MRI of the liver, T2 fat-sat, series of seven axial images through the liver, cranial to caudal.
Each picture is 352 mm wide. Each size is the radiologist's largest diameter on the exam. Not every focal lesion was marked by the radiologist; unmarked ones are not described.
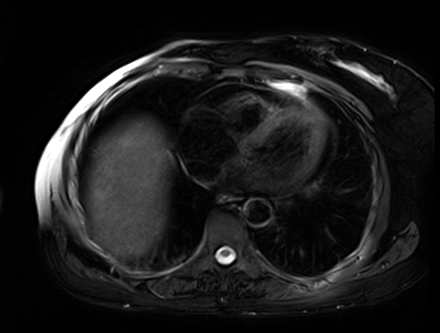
1. A 1.4 cm observation in segment 7 is mildly hyperintense on T2.
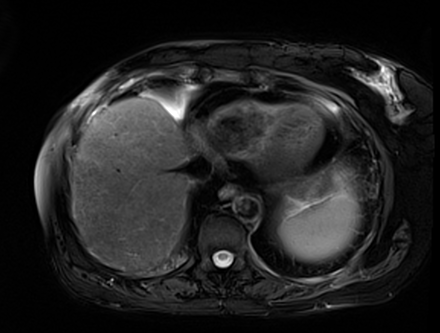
2.
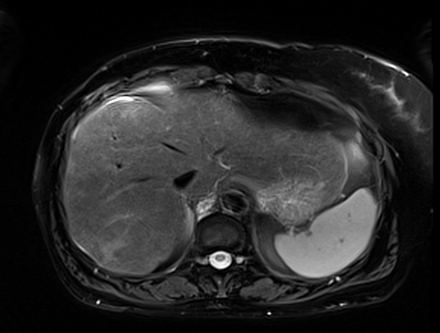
3. An observation of 3.0 cm in segment 7 is mildly hyperintense on T2.
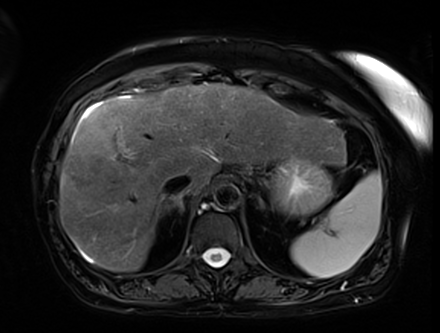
4.
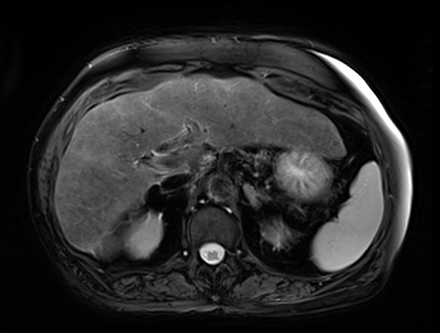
5.
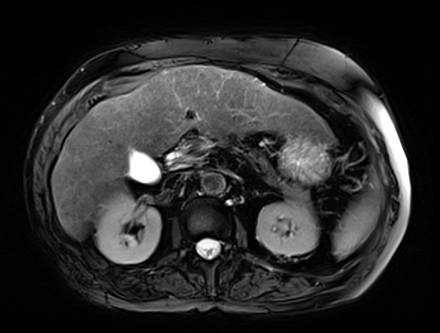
6.
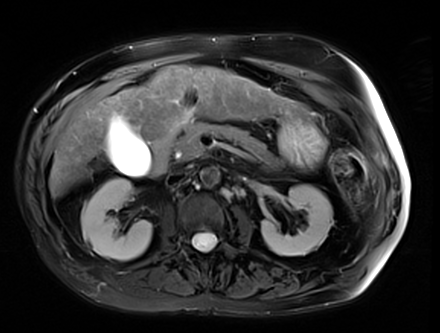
7.
Conclusion: Two lesions marked on this exam: 1.4 cm segment 7 observation, LR-5, HCC by imaging; observation of 3.0 cm in segment 7, LR-5, HCC by imaging. Recorded pattern: multiple tumors; Barcelona criteria: early stage. Known cirrhosis. Background liver as recorded for the exam: moderate cirrhotic distortion.